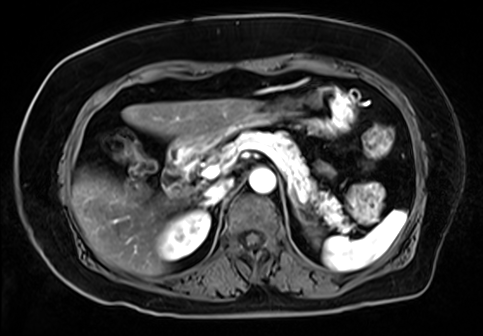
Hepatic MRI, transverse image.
Arterial phase T1 with fat suppression.
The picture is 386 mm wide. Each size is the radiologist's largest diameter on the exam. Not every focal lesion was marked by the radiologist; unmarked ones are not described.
Summary: No hepatocellular carcinoma was diagnosed in this patient. Chronic liver disease without cirrhosis.
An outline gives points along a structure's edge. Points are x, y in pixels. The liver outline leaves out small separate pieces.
Liver outline: (82, 176) (107, 178) (124, 187) (139, 189) (143, 192) (145, 198) (149, 202) (160, 203) (167, 206) (167, 210) (159, 227) (156, 247) (158, 255) (164, 261) (163, 269) (156, 273) (148, 273) (138, 269) (128, 268) (111, 260) (93, 245) (84, 230) (73, 203) (74, 185). A separate part of the liver in this plane: (226, 99) (247, 101) (251, 106) (234, 118) (219, 120) (195, 131) (163, 133) (135, 124) (129, 121) (123, 114) (125, 110) (134, 106) (165, 106).